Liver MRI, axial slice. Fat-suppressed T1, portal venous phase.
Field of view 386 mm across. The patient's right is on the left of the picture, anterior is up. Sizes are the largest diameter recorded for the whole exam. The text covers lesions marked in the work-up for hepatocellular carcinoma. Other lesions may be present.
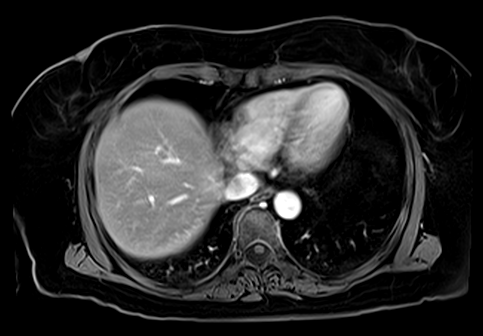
Impression: This patient had no HCC. Chronic liver disease without cirrhosis.
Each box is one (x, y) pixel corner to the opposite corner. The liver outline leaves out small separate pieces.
Bounding box of the liver: (96, 100) to (224, 255).